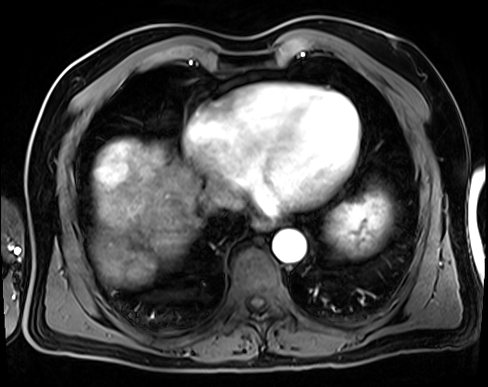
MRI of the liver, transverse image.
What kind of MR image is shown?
Fat-suppressed T1, arterial phase.
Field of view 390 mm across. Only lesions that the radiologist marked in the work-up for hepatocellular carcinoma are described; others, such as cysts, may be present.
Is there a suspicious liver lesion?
This image shows a 70 mm segment 8 lesion. It enhances more than the liver in the arterial phase.
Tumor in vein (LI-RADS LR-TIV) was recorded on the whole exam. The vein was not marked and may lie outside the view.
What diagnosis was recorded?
Recorded as hepatocellular carcinoma.